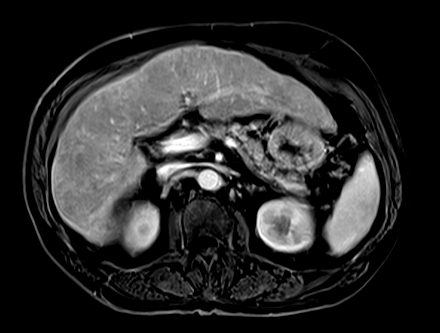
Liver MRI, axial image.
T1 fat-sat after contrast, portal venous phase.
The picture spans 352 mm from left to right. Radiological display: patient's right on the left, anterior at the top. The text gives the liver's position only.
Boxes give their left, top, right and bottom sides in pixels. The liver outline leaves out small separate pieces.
Bounding box of the liver: left=57, top=51, right=326, bottom=237.